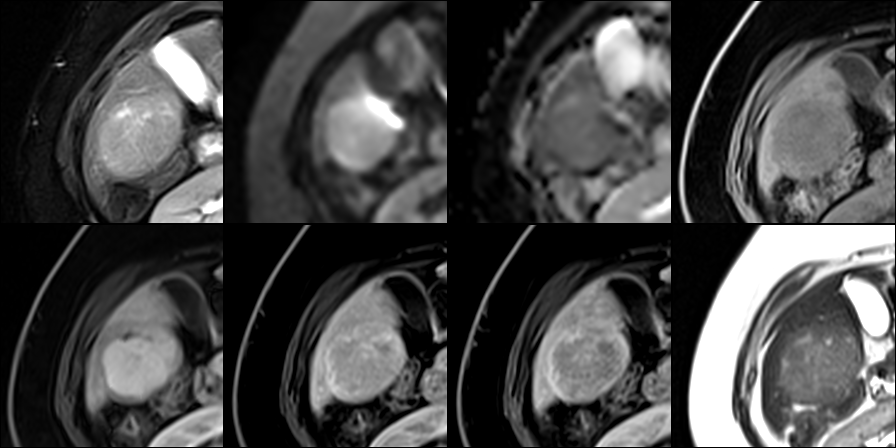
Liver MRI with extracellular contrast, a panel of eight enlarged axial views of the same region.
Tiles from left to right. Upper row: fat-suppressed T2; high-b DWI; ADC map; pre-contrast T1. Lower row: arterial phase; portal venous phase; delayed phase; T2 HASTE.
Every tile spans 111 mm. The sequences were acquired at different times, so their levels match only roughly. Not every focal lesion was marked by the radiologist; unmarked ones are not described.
A 47 mm segment 5 observation is seen. It is slightly brighter than the liver on T2. It is markedly hyperintense on high b-value diffusion. It can be seen on the ADC map. It has low signal on pre-contrast T1. It enhances more than the liver in the arterial phase. It is about isointense to the liver in the portal venous phase and is bordered by an enhancing capsule. It shows washout in the delayed phase.
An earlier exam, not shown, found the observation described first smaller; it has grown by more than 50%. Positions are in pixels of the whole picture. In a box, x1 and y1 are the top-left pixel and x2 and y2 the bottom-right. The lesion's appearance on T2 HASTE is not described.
On the ADC map tile, the observation lies within x1=548 y1=102 x2=610 y2=165. Also recorded: mosaic architecture. LR-5 (definitely HCC). Tissue diagnosis: well differentiated HCC.